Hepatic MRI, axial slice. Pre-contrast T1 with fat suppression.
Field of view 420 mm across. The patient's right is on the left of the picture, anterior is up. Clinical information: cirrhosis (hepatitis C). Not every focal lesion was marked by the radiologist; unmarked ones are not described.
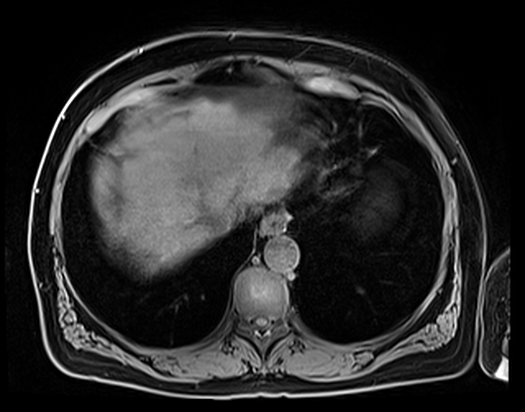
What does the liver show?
No hepatocellular carcinoma was diagnosed in this patient.